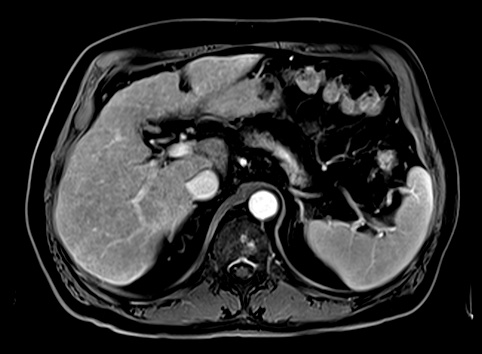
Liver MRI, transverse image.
T1 fat-sat after contrast, delayed phase.
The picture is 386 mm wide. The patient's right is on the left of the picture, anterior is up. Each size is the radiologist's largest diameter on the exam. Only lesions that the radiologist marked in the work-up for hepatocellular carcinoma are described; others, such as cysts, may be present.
Findings: This image shows a 10 mm segment III nodule. It is about isointense to the liver in the delayed phase and has an enhancing capsule. Washout in the delayed phase was recorded for this lesion and is subtle at most on this image.
Summary: With all sequences, the radiologist's category is LR-5, definitely HCC. Diagnosed as hepatocellular carcinoma on imaging.